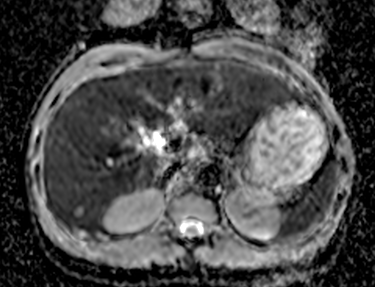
MRI abdomen, liver protocol, axial slice.
Apparent diffusion coefficient map.
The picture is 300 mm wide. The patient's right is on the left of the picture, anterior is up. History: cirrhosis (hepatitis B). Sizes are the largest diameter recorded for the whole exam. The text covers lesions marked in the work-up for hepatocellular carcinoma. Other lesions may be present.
{"findings": "This image shows a 14 mm observation in segment 5. It is visible on the ADC map. It is cut away from its widest part here. There is an observation of 12 mm in segment 2. It is dark on the ADC map. This slice passes off its center. 18 mm segment 2 observation. It is visible on the ADC map.",
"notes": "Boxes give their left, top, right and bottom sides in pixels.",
"position": "The observation in segment 5 lies within left=108, top=144, right=121, bottom=156. Bounding box of the 12 mm observation in segment 2: left=174, top=77, right=184, bottom=90. Bounding box of the 18 mm observation in segment 2: left=202, top=75, right=219, bottom=93.", "impression": "Whole exam. The observation in segment 5: LR-5, HCC by imaging. The 12 mm observation in segment 2: LR-5, HCC by imaging. The 18 mm observation in segment 2: LR-5, HCC by imaging."}